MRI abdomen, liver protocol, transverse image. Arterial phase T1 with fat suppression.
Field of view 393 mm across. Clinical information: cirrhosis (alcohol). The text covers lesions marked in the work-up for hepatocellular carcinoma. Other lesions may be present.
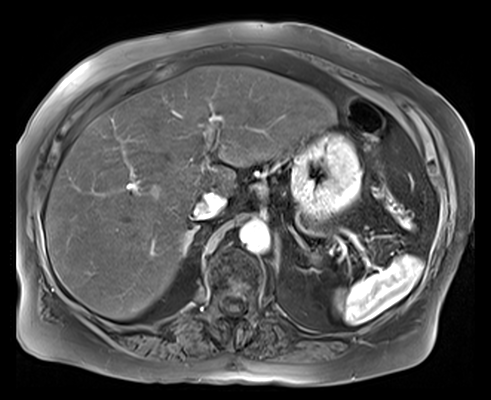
13 mm segment VIII observation. It enhances more than the liver in the arterial phase.
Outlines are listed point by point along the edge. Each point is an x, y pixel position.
Outline of the observation: 155,185 159,187 157,199 155,199 151,194 151,190.